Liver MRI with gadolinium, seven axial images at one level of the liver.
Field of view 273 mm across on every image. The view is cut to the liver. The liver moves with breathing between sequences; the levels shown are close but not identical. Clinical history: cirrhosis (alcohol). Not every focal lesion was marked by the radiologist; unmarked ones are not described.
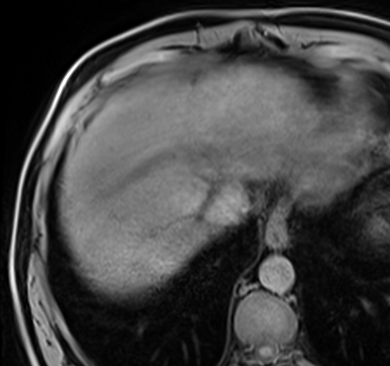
Image 1 of 7: Pre-contrast T1 with fat suppression.
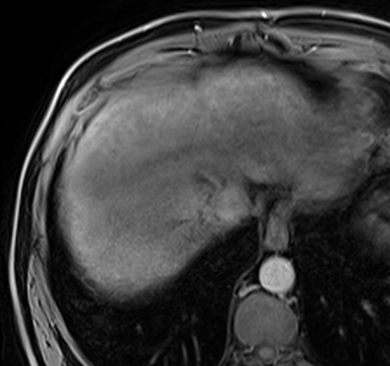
Image 2 of 7: Arterial phase T1 with fat suppression.
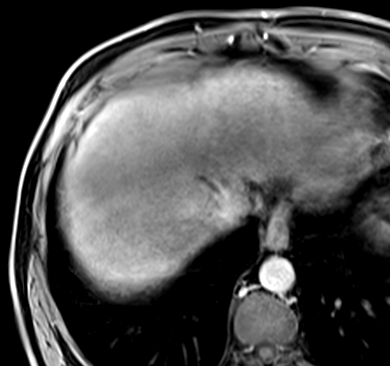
Image 3 of 7: T1 fat-sat after contrast, portal venous phase.
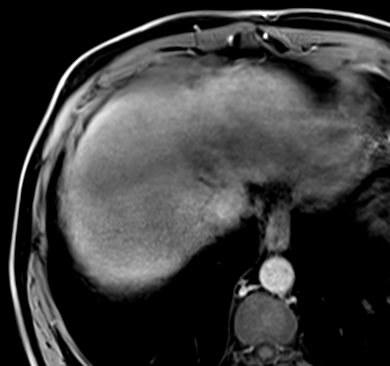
Image 4 of 7: Delayed phase T1 with fat suppression.
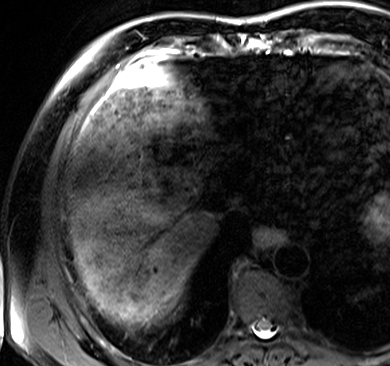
Image 5 of 7: T2 with fat suppression.
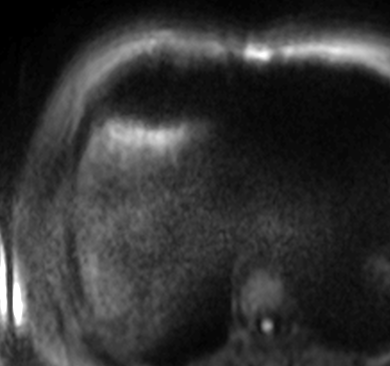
Image 6 of 7: Diffusion-weighted, high b-value (b = 600 s/mm²).
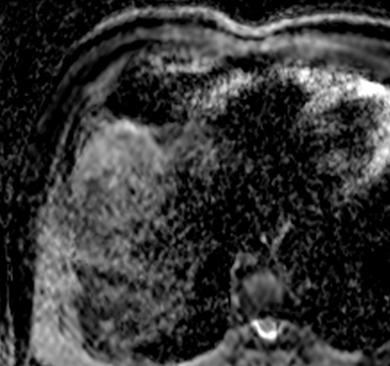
Image 7 of 7: Apparent diffusion coefficient map.
Conclusion: No HCC was found on this exam.